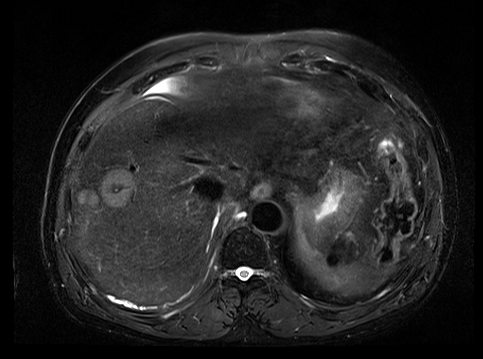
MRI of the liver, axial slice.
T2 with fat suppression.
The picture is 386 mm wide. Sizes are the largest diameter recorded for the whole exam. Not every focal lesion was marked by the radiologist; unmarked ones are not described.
Findings: A 21 mm nodule in segment 8 is seen. It has high signal on T2. Mass of 37 mm in segment 8. It has high signal on T2.
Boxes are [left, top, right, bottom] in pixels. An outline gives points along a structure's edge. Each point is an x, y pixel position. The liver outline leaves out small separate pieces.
Bounding box of the 21 mm nodule in segment 8: [79, 189, 99, 207]. The 37 mm mass in segment 8 lies within [101, 169, 133, 205].
Conclusion: Whole exam. The 21 mm nodule in segment 8: LR-5, HCC by imaging. The 37 mm mass in segment 8: LR-5, biopsy-proven HCC.
Liver outline: 169,92 193,93 221,103 249,121 249,125 238,144 235,153 218,160 194,178 189,184 190,190 196,196 210,200 213,205 209,212 209,223 203,241 200,261 194,275 186,286 172,297 145,299 112,289 93,273 87,263 82,241 75,226 75,197 82,169 88,158 102,141 109,127 117,118 129,107 142,99 156,94.